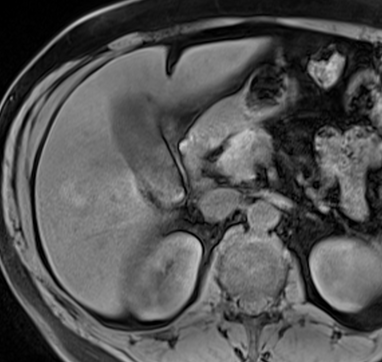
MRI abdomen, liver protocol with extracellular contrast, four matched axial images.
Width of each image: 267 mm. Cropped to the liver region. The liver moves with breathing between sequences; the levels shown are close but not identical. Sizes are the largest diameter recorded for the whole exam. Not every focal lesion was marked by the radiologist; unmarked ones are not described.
(1/4) Unenhanced T1 fat-sat. A 24 mm segment 5 lesion is slightly brighter than the liver on pre-contrast T1.
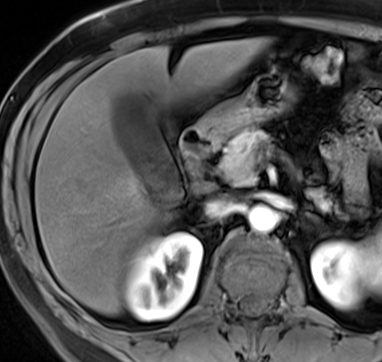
(2/4) T1 fat-sat after contrast, arterial phase. The lesion has no correlate in the arterial phase.
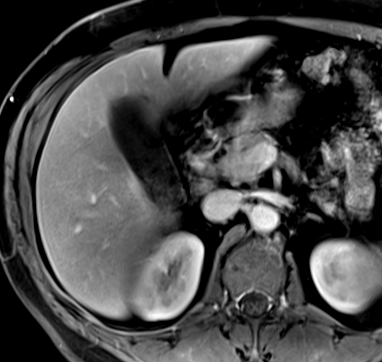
(3/4) Portal venous phase T1 with fat suppression. The lesion is not visible in the portal venous phase.
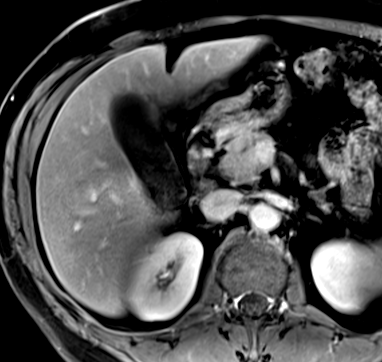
(4/4) Fat-suppressed T1, delayed phase. The lesion has no correlate in the delayed phase.
Impression: 24 mm lesion in segment 5. LI-RADS category LR-3 (intermediate probability of malignancy). The radiologist's working diagnosis was a dysplastic nodule.